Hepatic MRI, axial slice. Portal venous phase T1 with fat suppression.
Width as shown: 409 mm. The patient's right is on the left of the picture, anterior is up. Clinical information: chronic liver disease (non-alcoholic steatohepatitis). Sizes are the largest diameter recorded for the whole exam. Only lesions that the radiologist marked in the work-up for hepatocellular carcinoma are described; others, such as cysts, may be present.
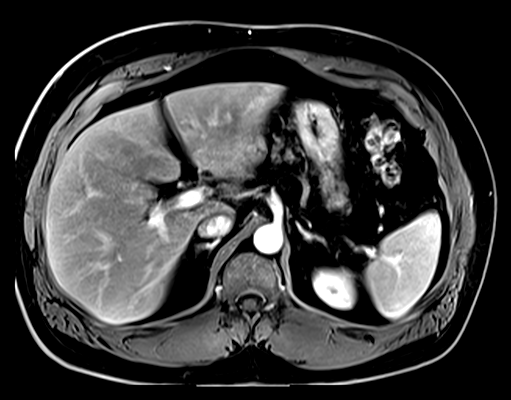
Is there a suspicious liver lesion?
No hepatocellular carcinoma was diagnosed in this patient.
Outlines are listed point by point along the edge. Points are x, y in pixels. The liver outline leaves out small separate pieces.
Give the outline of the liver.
Liver outline: (156, 101) (158, 102) (159, 115) (164, 126) (165, 134) (162, 146) (165, 152) (176, 162) (178, 171) (168, 181) (157, 179) (154, 176) (144, 177) (145, 182) (154, 191) (154, 197) (145, 206) (144, 219) (146, 221) (156, 221) (167, 216) (190, 212) (196, 207) (209, 201) (218, 202) (234, 210) (214, 212) (204, 217) (194, 227) (184, 240) (172, 263) (165, 282) (161, 301) (156, 306) (142, 314) (128, 319) (104, 319) (95, 314) (63, 285) (52, 262) (49, 236) (51, 234) (51, 199) (54, 178) (62, 160) (87, 129) (109, 116) (138, 109). A separate part of the liver in this plane: (218, 84) (267, 84) (274, 85) (279, 88) (284, 87) (281, 95) (267, 110) (262, 119) (261, 131) (264, 137) (264, 153) (259, 157) (251, 169) (240, 178) (221, 178) (206, 167) (203, 167) (188, 151) (176, 126) (165, 109) (166, 99) (178, 91) (193, 90) (195, 88) (204, 88).